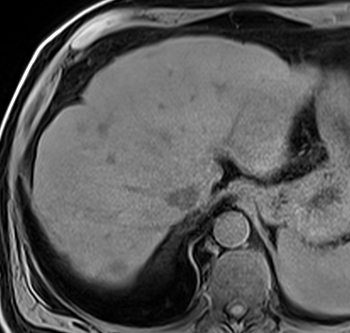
Liver MRI with gadolinium, seven matched axial images.
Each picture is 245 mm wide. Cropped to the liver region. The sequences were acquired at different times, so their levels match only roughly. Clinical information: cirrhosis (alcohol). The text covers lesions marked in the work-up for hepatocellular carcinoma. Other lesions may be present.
Image 1: Pre-contrast T1 with fat suppression. A 12 mm segment VIII observation is hypointense on pre-contrast T1.
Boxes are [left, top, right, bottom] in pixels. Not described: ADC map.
Position of the observation in segment VIII: [77, 122, 87, 131].
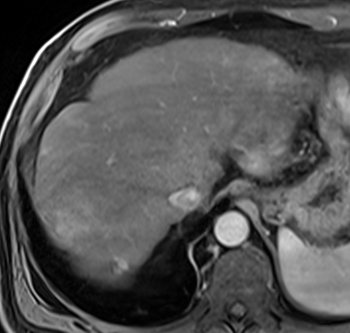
Image 2: T1 fat-sat after contrast, arterial phase. The observation in segment VIII has nearly the same signal as the liver in the arterial phase. The observation in segment VIII lies within [79, 120, 87, 133].
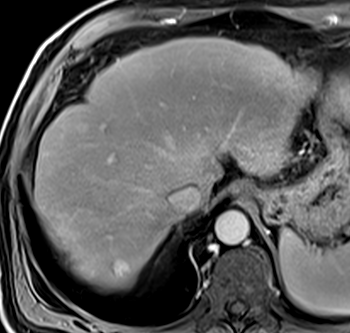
Image 3: Portal venous phase T1 with fat suppression. The observation in segment VIII does not wash out in the portal venous phase and shows no capsule. Bounding box of the observation in segment VIII: [77, 122, 86, 133].
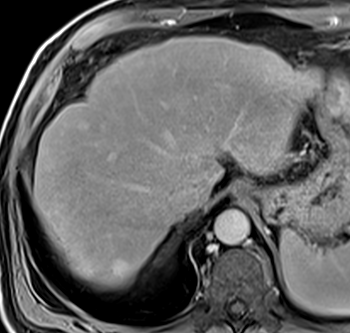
Image 4: Fat-suppressed T1, delayed phase. The observation in segment VIII shows no washout in the delayed phase. The observation in segment VIII lies within [79, 120, 88, 129].
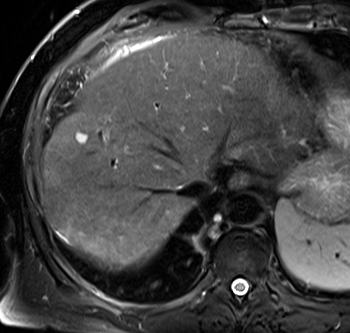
Image 5: Fat-suppressed T2. The observation in segment VIII is brighter than the liver on T2. Position of the observation in segment VIII: [75, 130, 87, 144].
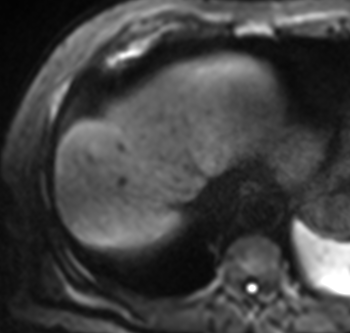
Image 6: DWI at high b-value (b = 600 s/mm²). The observation in segment VIII is not visible on high b-value diffusion.
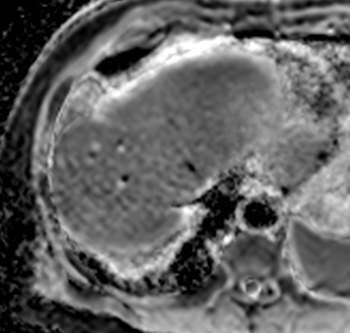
Image 7: Apparent diffusion coefficient map.
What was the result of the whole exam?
12 mm observation in segment VIII. LI-RADS category LR-2 (probably benign). Final label: hemangioma. A further 15 mm observation in segment VII is also in view (LR-2, hemangioma).